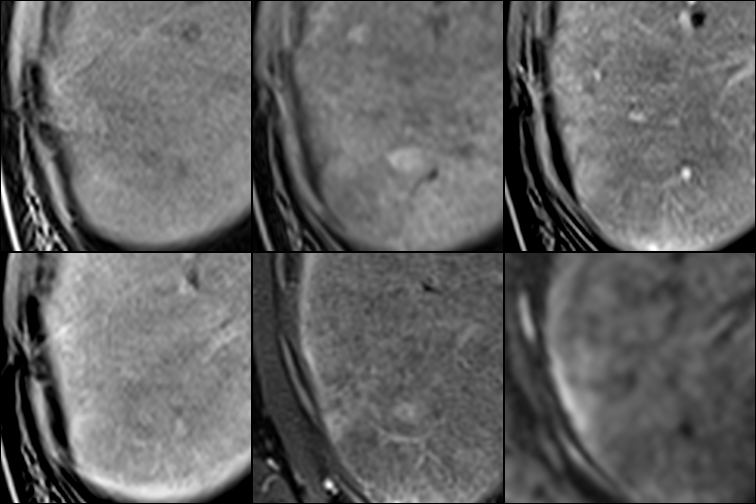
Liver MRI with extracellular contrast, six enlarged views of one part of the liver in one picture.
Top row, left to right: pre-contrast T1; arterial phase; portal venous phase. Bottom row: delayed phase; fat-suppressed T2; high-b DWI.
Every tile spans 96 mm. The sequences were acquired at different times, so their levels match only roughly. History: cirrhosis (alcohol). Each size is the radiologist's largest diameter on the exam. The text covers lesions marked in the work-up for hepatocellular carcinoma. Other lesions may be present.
Description: A 13 mm segment 7 observation is seen. It is darker than the liver on pre-contrast T1. It enhances more than the liver in the arterial phase. It does not wash out in the portal venous phase and has no enhancing capsule. It has high signal on T2. It cannot be told from the liver in the delayed phase or on high b-value diffusion.
Impression: 13 mm segment 7 observation. LI-RADS category LR-2 (probably benign). Recorded as a hemangioma.